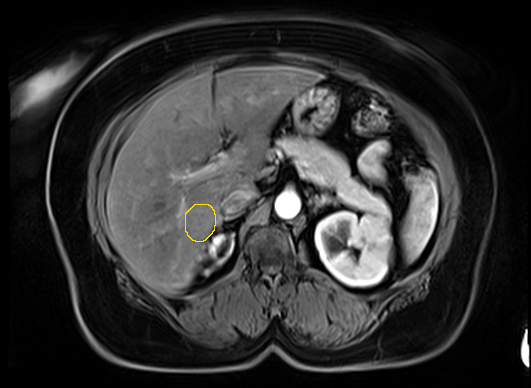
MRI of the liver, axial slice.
T1 fat-sat after contrast, arterial phase.
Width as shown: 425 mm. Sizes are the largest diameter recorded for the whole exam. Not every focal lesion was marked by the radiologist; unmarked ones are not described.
Reading: There is an observation of 30 mm in segment VII. It enhances slightly more than the liver in the arterial phase.
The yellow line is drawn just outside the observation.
IMPRESSION: On the whole exam it was read as LI-RADS category LR-5 (definitely HCC). Tissue diagnosis: well differentiated HCC.